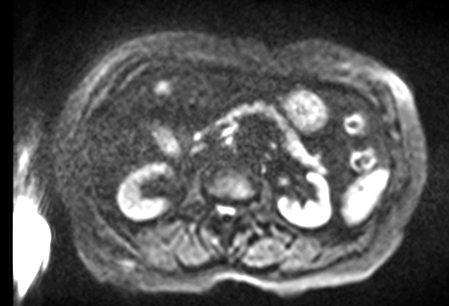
MRI of the liver, axial slice.
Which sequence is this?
Diffusion-weighted, high b-value (b = 800).
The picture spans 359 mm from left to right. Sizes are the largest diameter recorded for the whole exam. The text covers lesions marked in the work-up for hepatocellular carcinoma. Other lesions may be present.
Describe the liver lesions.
A 14 mm segment 4 nodule is seen. It is markedly hyperintense on high b-value diffusion.
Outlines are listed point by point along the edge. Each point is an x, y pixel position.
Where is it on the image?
Outline of the nodule: (161, 81) (164, 81) (168, 85) (168, 90) (164, 93) (157, 91) (157, 85).
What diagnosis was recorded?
On the whole exam it was read as LR-5, definitely HCC. Biopsy: well differentiated hepatocellular carcinoma.